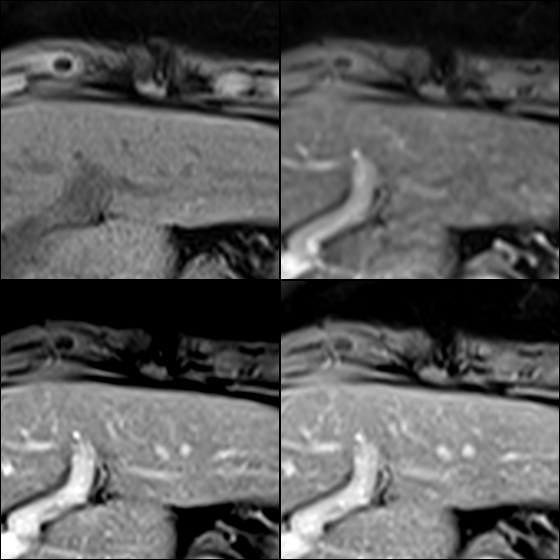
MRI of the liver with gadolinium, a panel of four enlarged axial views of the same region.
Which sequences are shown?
Tiles from left to right. Upper row: pre-contrast T1; arterial phase. Lower row: portal venous phase; delayed phase.
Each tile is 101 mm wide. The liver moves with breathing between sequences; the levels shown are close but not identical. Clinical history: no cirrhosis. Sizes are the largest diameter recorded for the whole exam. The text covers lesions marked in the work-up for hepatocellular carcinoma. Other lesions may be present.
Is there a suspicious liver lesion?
No hepatocellular carcinoma was diagnosed in this patient.